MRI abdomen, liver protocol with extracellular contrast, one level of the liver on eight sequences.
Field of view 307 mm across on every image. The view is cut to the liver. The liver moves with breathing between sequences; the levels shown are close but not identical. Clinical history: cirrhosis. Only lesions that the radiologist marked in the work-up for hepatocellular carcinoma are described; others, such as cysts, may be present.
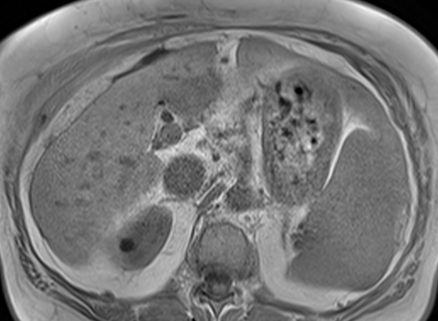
Image 1: T1 in-phase.
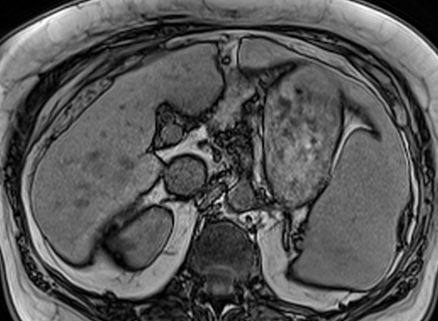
Image 2: T1 out-of-phase.
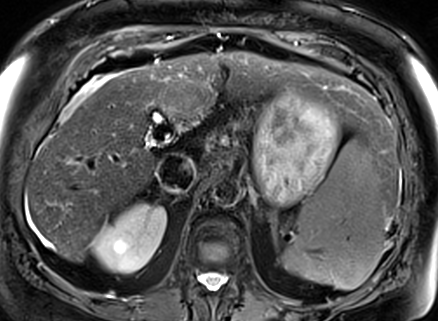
Image 3: Fat-suppressed T2. A 4.4 cm mass in segment IV has nearly the same signal as the liver on T2.
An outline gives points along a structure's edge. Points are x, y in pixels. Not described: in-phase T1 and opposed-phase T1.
The outline of the mass runs through 183,78 210,85 214,92 214,102 210,107 192,117 172,117 163,106 161,93 171,83.
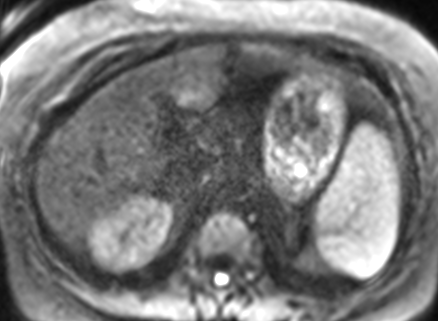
Image 4: DWI at high b-value (b = 800). The mass is slightly brighter than the liver on high b-value diffusion. The outline of the mass runs through 199,72 215,72 224,79 224,82 217,90 217,98 208,107 195,111 177,103 171,88 183,78.
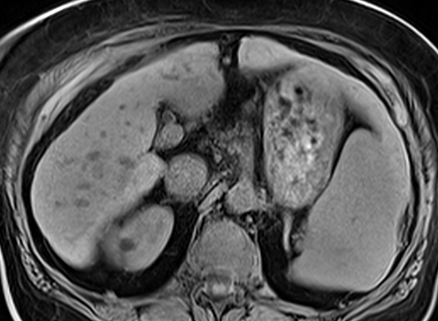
Image 5: Fat-suppressed T1 before contrast. The mass is darker than the liver on pre-contrast T1. The outline of the mass runs through 208,74 213,74 219,80 217,98 210,105 200,110 188,110 181,107 176,102 179,86 184,81.
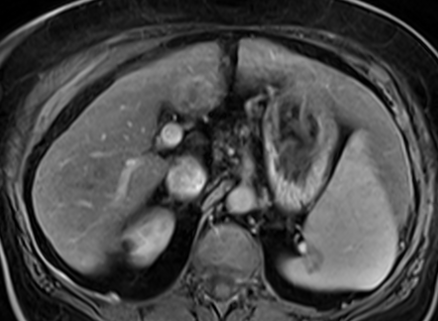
Image 6: Arterial phase T1 with fat suppression. The mass is about isointense to the liver in the arterial phase. Outline of the mass: 205,72 213,72 219,78 224,87 223,96 217,104 204,114 194,118 188,117 179,111 173,103 172,91 179,81.
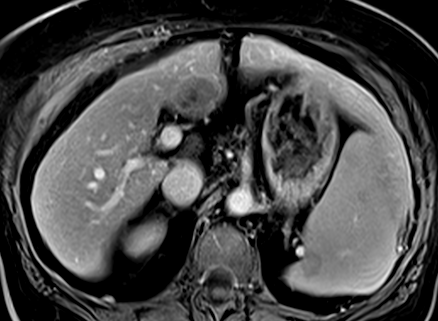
Image 7: Portal venous phase T1 with fat suppression. The mass washes out in the portal venous phase. The outline of the mass runs through 189,77 210,78 217,83 221,90 214,107 202,116 184,116 172,104 172,91 178,83.
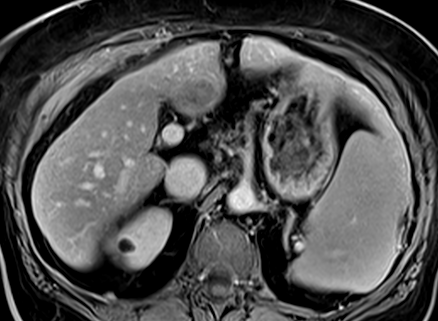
Image 8: Delayed phase T1 with fat suppression. The mass washes out in the delayed phase. The outline of the mass runs through 198,76 209,79 217,96 208,107 197,113 183,112 174,100 172,90 184,79.
Description: The radiologist also recorded an enhancing capsule. Arterial phase hyperenhancement was recorded for this lesion but is not obvious on these images.
IMPRESSION: 4.4 cm segment IV mass. Further features on the exam: fat in the lesion. LR-5 (definitely HCC). Diagnosed as hepatocellular carcinoma on imaging.